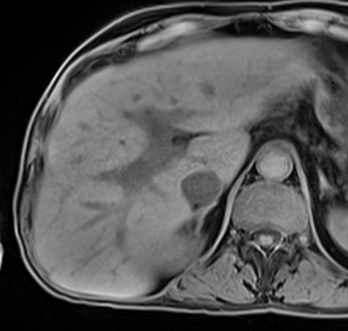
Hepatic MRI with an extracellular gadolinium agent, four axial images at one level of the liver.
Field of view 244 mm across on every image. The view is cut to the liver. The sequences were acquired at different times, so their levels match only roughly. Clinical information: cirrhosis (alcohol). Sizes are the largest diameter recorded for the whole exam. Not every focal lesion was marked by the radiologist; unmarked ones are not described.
Image 1: Fat-suppressed T1 before contrast.
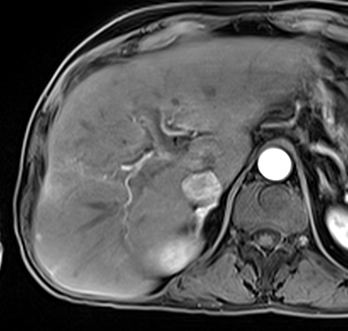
Image 2: Fat-suppressed T1, arterial phase.
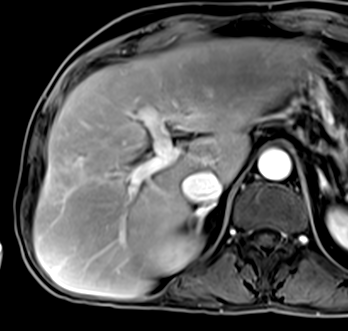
Image 3: Fat-suppressed T1, portal venous phase.
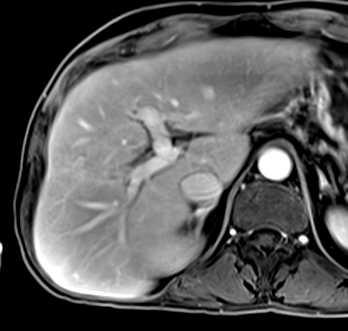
Image 4: Delayed phase T1 with fat suppression.
Conclusion: No hepatocellular carcinoma was diagnosed in this patient.